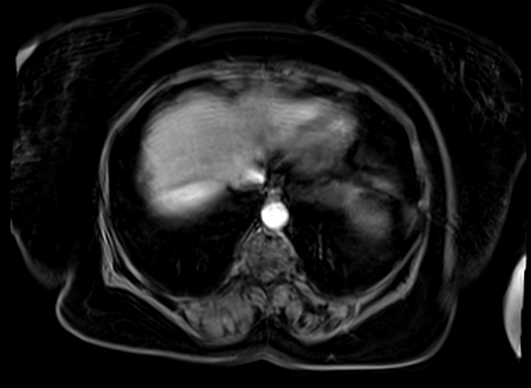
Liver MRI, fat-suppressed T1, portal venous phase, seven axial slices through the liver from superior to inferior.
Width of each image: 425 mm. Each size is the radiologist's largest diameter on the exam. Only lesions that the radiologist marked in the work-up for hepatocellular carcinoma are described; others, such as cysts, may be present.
(1/7)
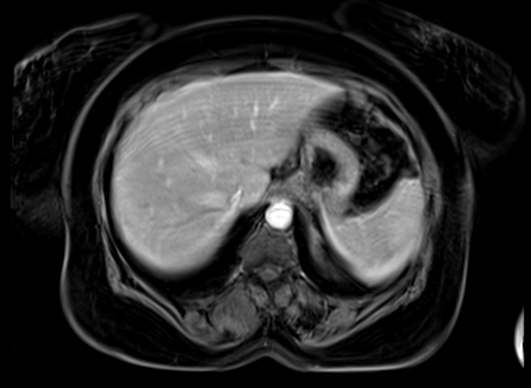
(2/7)
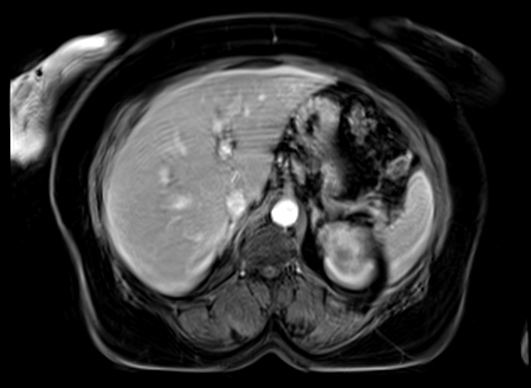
(3/7)
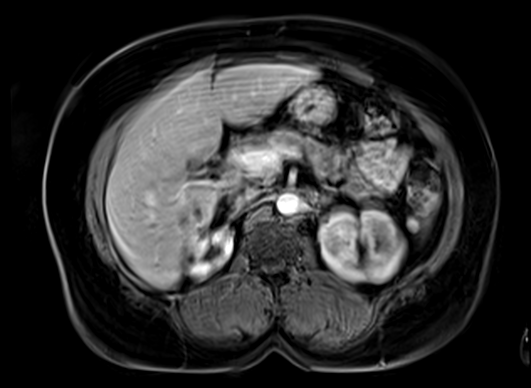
(4/7) A 30 mm segment 7 observation washes out in the portal venous phase and shows no capsule.
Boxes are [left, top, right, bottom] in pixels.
Bounding box of the observation in segment 7: [178, 202, 211, 234].
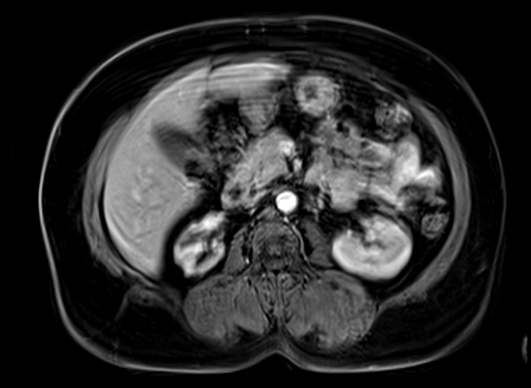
(5/7)
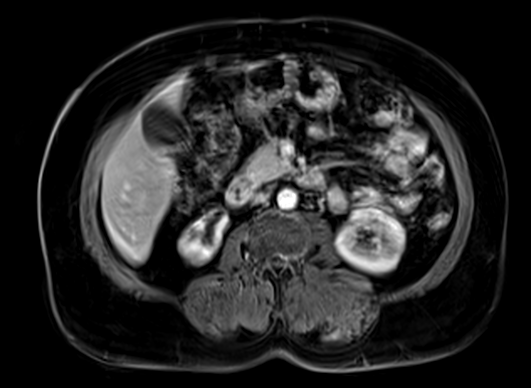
(6/7) An 18 mm segment 5 observation remains hyperintense to the liver in the portal venous phase without washout and shows no capsule. The observation in segment 5 lies within [161, 168, 174, 182].
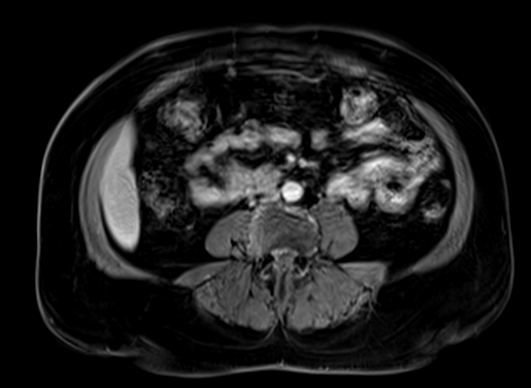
(7/7)
IMPRESSION: Marked on the whole exam (two): 30 mm segment 7 observation, LR-5, biopsy-proven HCC; observation of 18 mm in segment 5, LR-5, HCC by imaging. Recorded pattern: multiple tumors; Barcelona criteria: early stage. The liver is cirrhotic. Background liver as recorded for the exam: no cirrhotic distortion.